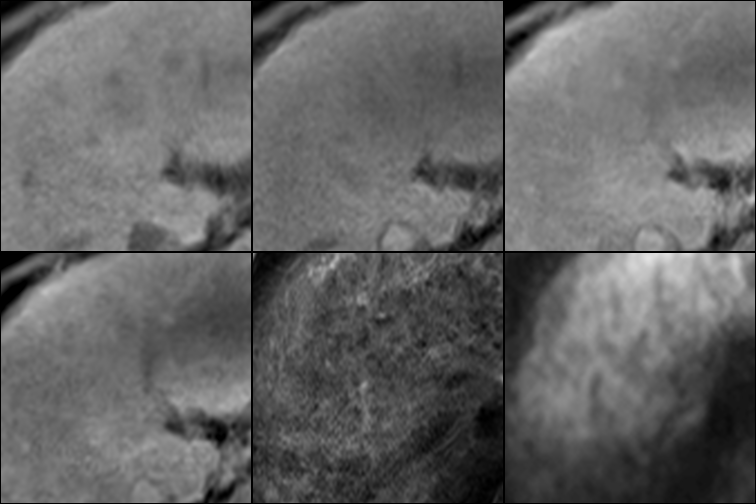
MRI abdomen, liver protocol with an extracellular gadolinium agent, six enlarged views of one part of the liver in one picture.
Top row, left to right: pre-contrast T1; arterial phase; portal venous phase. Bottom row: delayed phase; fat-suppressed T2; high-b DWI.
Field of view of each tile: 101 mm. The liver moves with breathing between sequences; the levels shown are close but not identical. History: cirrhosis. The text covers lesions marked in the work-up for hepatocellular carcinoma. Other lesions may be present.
Conclusion: This patient had no HCC.